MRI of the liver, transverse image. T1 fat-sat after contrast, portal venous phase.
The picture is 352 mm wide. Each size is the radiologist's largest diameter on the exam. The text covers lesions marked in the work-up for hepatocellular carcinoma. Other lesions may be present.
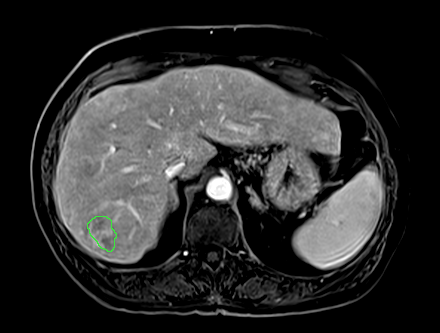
Reading: A 30 mm segment VII observation is seen. It shows washout in the portal venous phase. An enhancing capsule in the portal venous phase was recorded for this lesion.
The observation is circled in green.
Impression: Reading of the full exam: LR-5 (definitely HCC). Diagnosed as hepatocellular carcinoma on imaging.